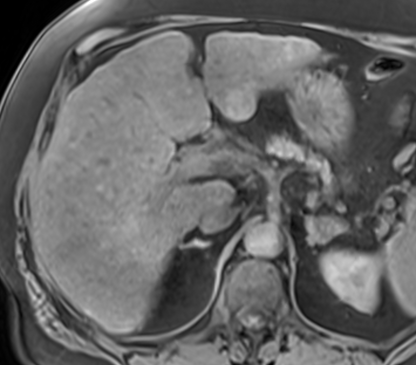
MRI of the liver with extracellular contrast, four axial images at one level of the liver.
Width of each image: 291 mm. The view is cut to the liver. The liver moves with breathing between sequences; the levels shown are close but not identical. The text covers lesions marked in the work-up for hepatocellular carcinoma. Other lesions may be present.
Image 1: Unenhanced T1 fat-sat. A 17 mm segment 6 observation is brighter than the liver on pre-contrast T1.
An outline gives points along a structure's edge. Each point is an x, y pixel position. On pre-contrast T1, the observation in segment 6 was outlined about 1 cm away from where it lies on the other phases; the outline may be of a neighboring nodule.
Outline of the observation in segment 6: 129,219 136,221 137,232 134,235 130,235 125,230 125,222.
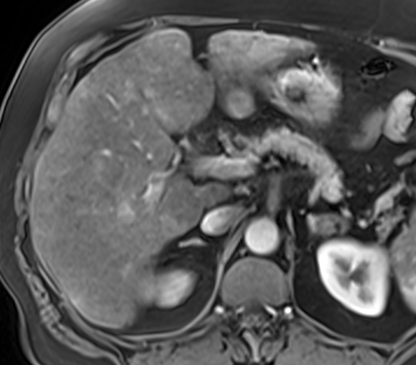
Image 2: Arterial phase T1 with fat suppression. The observation in segment 6 is hyperenhancing in the arterial phase. Outline of the observation in segment 6: 123,202 125,202 134,213 132,221 123,221 118,216 118,209.
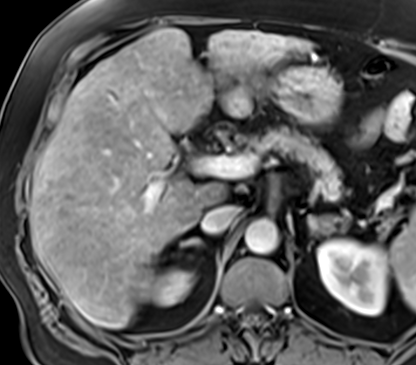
Image 3: Fat-suppressed T1, portal venous phase. The observation in segment 6 is about isointense to the liver in the portal venous phase. The outline of the observation in segment 6 runs through 122,202 125,202 134,214 134,218 130,221 124,220 118,212.
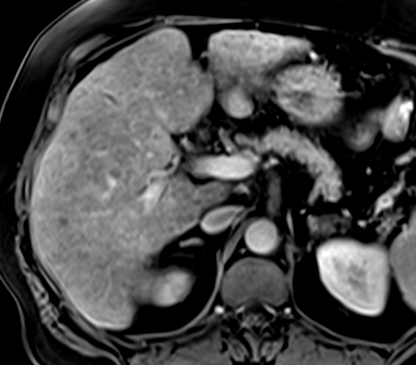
Image 4: Fat-suppressed T1, delayed phase. The observation in segment 6 is about isointense to the liver in the delayed phase and is bordered by an enhancing capsule. Outline of the observation in segment 6: 123,214 129,214 133,219 135,225 133,233 127,232 122,225.
The radiologist also recorded washout, which is at most subtle on these images. LI-RADS category LR-5 (definitely HCC). HCC by imaging criteria. Another marked finding is an observation of 25 mm in segment 3 (LR-5, HCC by imaging).